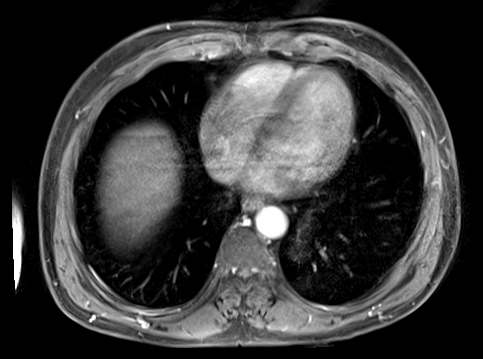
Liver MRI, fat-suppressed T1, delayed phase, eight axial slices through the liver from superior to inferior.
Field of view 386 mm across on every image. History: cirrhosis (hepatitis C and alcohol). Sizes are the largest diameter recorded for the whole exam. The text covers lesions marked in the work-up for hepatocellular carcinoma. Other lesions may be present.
(1/8)
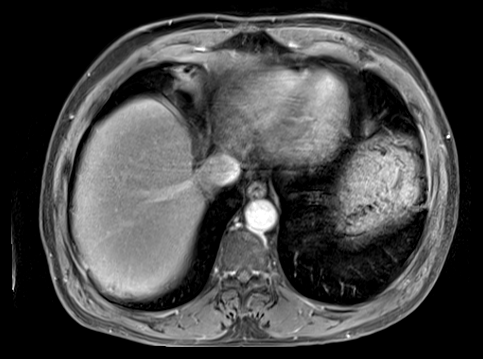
(2/8)
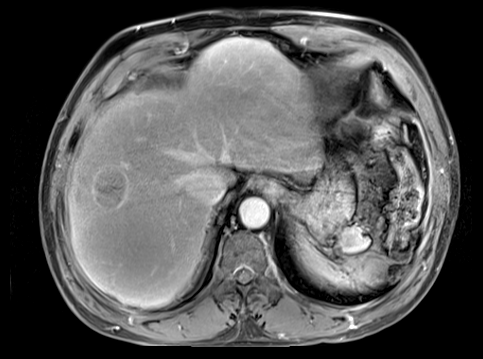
(3/8) A 21 mm segment 8 nodule is partly darker than the liver in the delayed phase (subtle washout). A 37 mm segment 8 mass shows washout in the delayed phase and is bordered by an enhancing capsule.
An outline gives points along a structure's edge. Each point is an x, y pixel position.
Outline of the 21 mm nodule in segment 8: (78, 187) (85, 188) (87, 191) (86, 202) (81, 208) (73, 207) (70, 202) (72, 192). Outline of the 37 mm mass in segment 8: (108, 168) (118, 168) (121, 171) (127, 185) (125, 188) (127, 192) (125, 201) (114, 208) (102, 207) (94, 201) (95, 177) (99, 172).
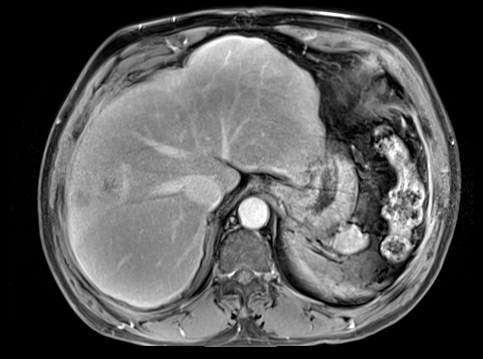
(4/8) The 21 mm nodule in segment 8 is seen again. The outline of the 21 mm nodule in segment 8 runs through (80, 188) (83, 188) (90, 197) (89, 204) (85, 209) (80, 207) (73, 208) (69, 204) (69, 195). The 37 mm mass in segment 8 is seen again. Outline of the 37 mm mass in segment 8: (114, 169) (123, 173) (124, 194) (119, 205) (108, 205) (100, 201) (97, 190) (101, 176).
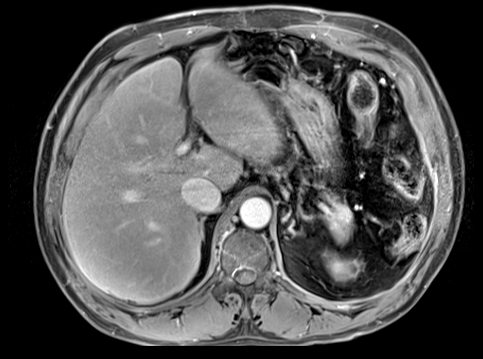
(5/8)
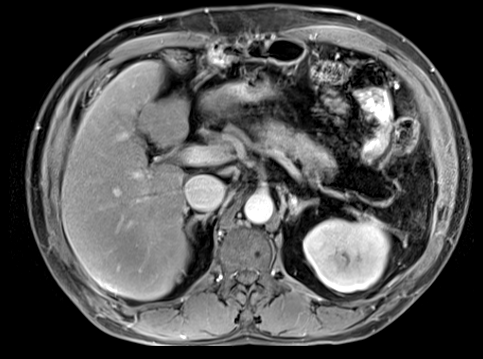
(6/8)
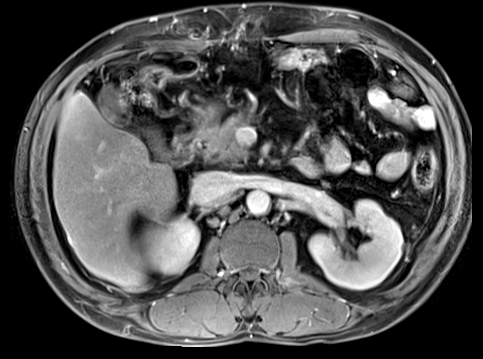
(7/8)
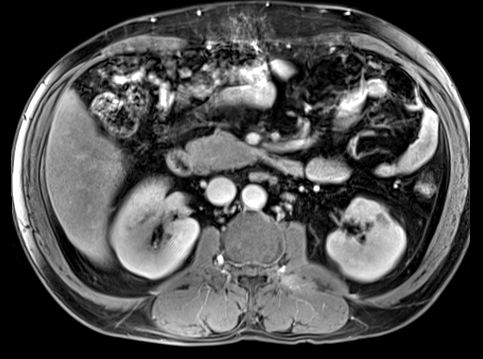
(8/8)
Marked on the whole exam (two): 21 mm segment 8 nodule, LR-5, HCC by imaging; 37 mm mass in segment 8, LR-5, biopsy-proven HCC. Multiple tumors, beyond early stage by the Barcelona criteria. The radiologist recorded moderate cirrhotic distortion.